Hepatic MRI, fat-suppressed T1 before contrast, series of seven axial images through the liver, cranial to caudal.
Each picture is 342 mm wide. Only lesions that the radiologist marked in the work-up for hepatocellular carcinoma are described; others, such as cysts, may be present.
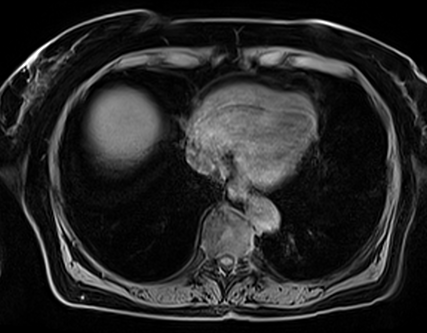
1.
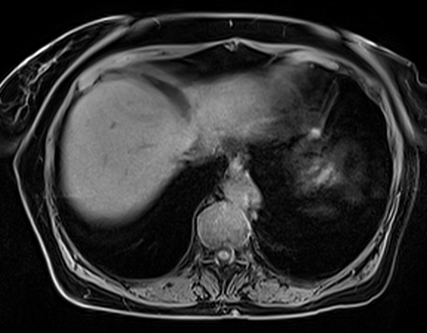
2.
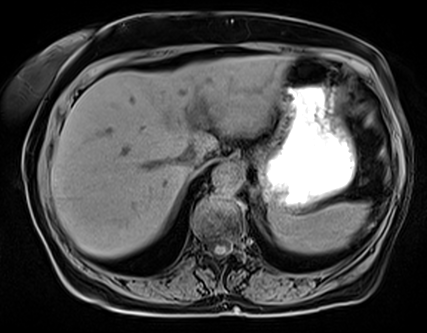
3.
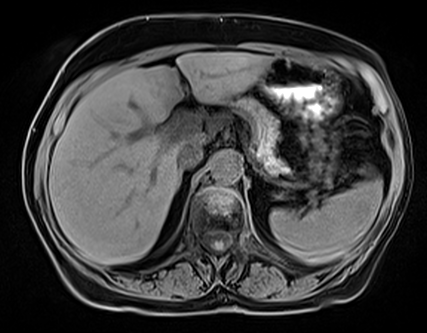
4.
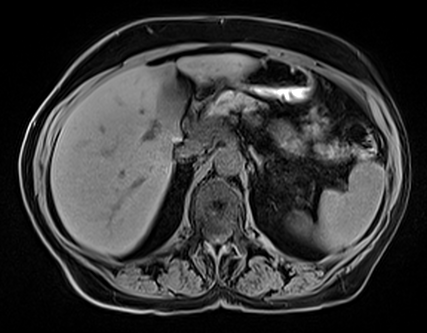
5.
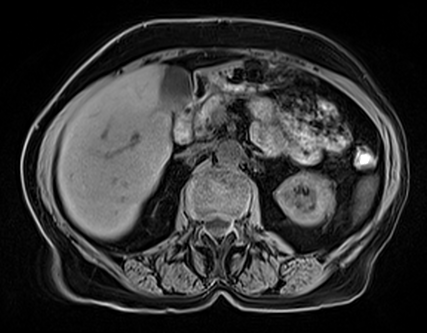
6.
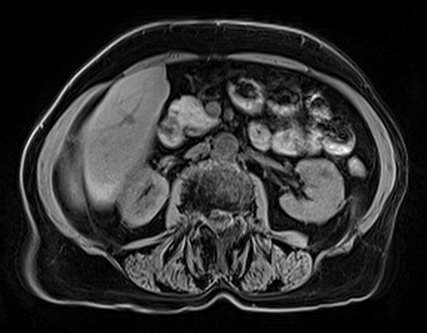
7.
Summary: This patient had no HCC. Known cirrhosis.